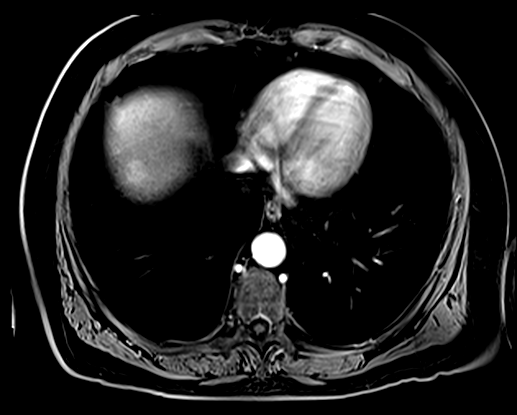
Liver MRI, transverse image.
T1 fat-sat after contrast, delayed phase.
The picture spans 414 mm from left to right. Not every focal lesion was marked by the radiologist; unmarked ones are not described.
FINDINGS: This image shows a 19 mm segment VIII nodule. It is brighter than the liver in the delayed phase and shows no capsule. Washout in the delayed phase was recorded for this lesion but is not obvious on this image.
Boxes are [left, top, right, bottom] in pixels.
Bounding box of the nodule: [126, 161, 147, 181].
Conclusion: With all sequences, the radiologist's category is LI-RADS category LR-4 (probably HCC). Recorded as a presumed dysplastic nodule; not diagnosed as HCC.